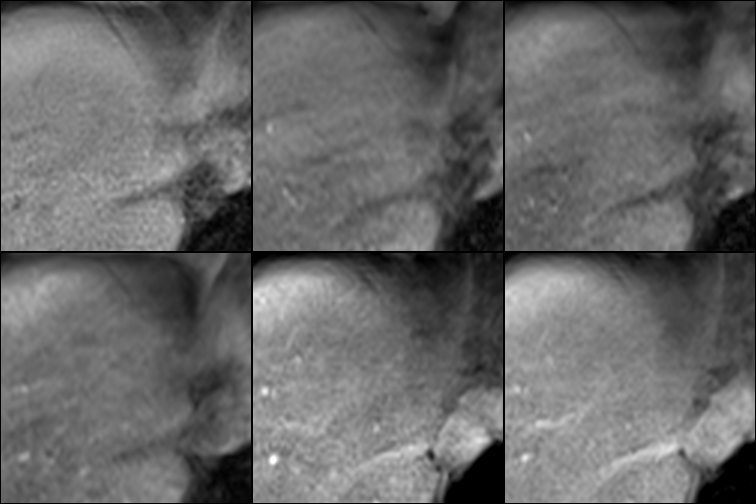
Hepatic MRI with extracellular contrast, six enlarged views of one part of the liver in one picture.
Top row, left to right: pre-contrast T1; arterial phase, first of three in one breath-hold; second of three arterial acquisitions. Bottom row: third of three arterial acquisitions; portal venous phase; delayed phase.
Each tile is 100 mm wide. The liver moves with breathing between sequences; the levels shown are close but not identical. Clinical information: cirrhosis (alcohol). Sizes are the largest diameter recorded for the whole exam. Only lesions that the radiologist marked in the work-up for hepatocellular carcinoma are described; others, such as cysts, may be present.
Conclusion: This patient had no HCC.